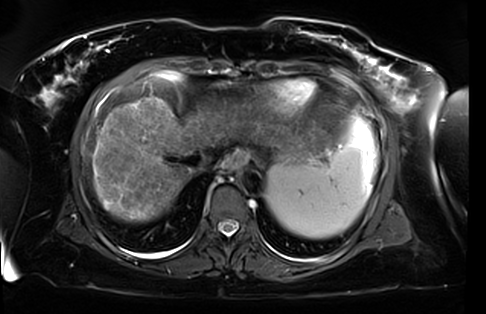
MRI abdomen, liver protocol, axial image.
Fat-suppressed T2.
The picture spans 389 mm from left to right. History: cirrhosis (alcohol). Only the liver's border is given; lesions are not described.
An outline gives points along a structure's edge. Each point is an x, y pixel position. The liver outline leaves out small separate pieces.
The outline of the liver runs through 148,97 155,97 166,103 172,112 172,118 177,123 206,100 213,99 215,97 243,97 245,99 265,103 267,110 258,128 248,140 240,140 236,137 224,134 212,143 200,143 195,148 182,153 160,151 160,160 164,164 182,167 188,171 186,180 183,181 171,200 159,212 146,217 123,218 107,209 100,201 99,191 94,177 94,149 108,117 119,106 129,105.